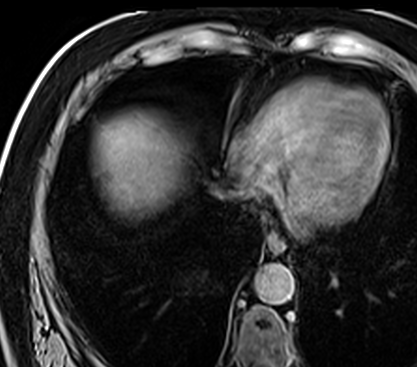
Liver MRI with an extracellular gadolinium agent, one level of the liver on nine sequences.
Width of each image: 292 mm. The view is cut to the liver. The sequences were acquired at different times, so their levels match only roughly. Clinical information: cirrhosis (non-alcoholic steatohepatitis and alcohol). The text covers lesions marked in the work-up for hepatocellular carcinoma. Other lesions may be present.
Image 1: Unenhanced T1 fat-sat. The lesion of 19 mm in segment 8 has no correlate on pre-contrast T1.
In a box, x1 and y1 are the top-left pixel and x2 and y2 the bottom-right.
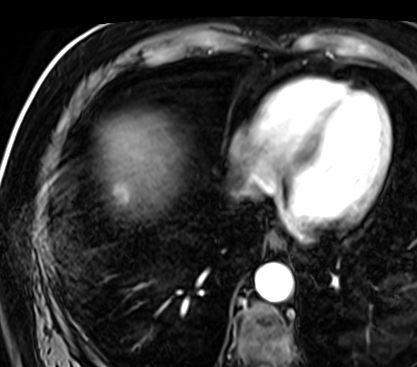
Image 2: First of three arterial acquisitions.
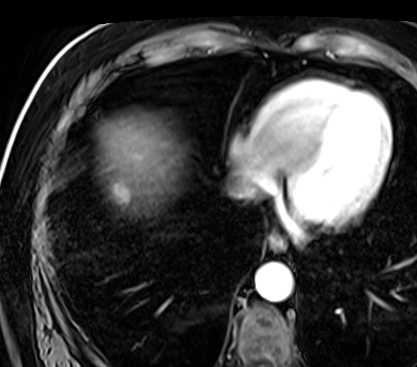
Image 3: Arterial phase, second of three in one breath-hold.
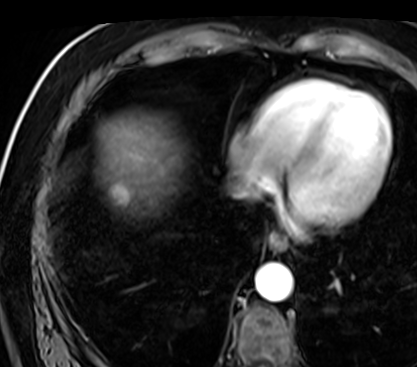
Image 4: Third of three arterial acquisitions. The lesion is hyperenhancing in the arterial phase. Bounding box of the lesion: x1=114 y1=187 x2=128 y2=202.
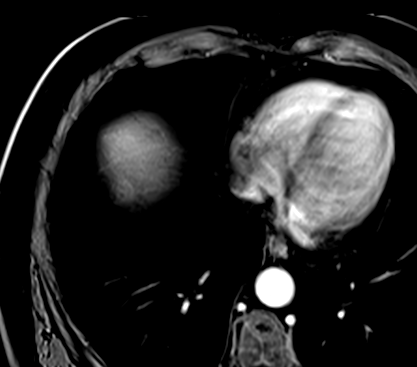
Image 5: Portal venous phase T1 with fat suppression. The lesion washes out in the portal venous phase and has no enhancing capsule. Position of the lesion: x1=118 y1=180 x2=132 y2=200.
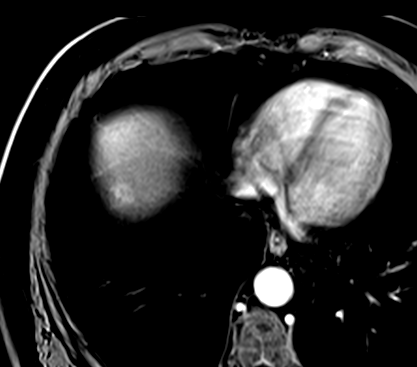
Image 6: T1 fat-sat after contrast, delayed phase. The lesion is brighter than the liver in the delayed phase. The lesion lies within x1=110 y1=186 x2=133 y2=206.
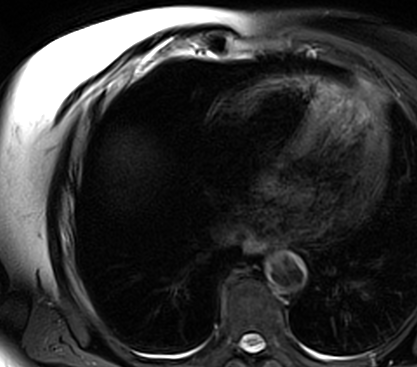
Image 7: T2 fat-sat. The lesion cannot be told from the liver on T2.
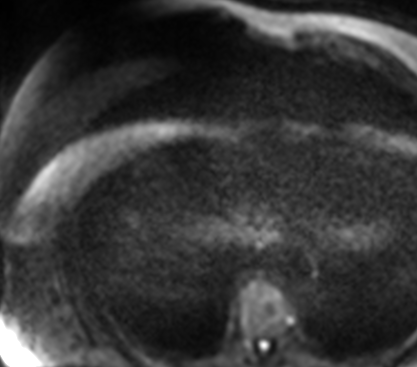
Image 8: DWI at high b-value (b = 800 s/mm²). The lesion cannot be told from the liver on high b-value diffusion.
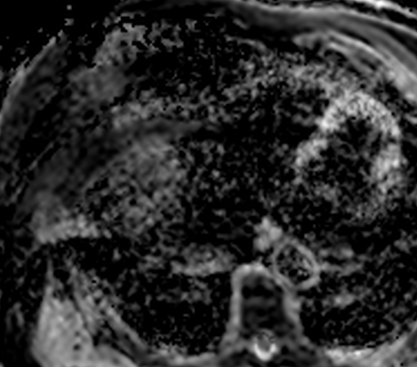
Image 9: Apparent diffusion coefficient map. The lesion cannot be told from the liver on the ADC map.
- Findings: There is no restricted diffusion.
- Impression: Lesion of 19 mm in segment 8. Major features: arterial phase hyperenhancement and washout. LI-RADS LR-4. The major features alone would give LR-5; the radiologist chose one step lower. The radiologist's working diagnosis was a dysplastic nodule.